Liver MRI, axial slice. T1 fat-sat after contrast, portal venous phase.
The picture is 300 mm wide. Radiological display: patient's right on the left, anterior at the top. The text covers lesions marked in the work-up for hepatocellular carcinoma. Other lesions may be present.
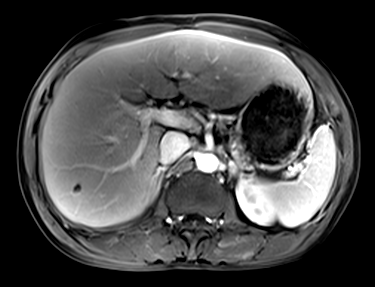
FINDINGS: There is a 14 mm segment 5 lesion. It shows subtle washout in the portal venous phase and has no enhancing capsule.
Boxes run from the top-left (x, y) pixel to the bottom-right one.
Position of the lesion: (116, 117) to (126, 129).
Summary: Reading of the full exam: LI-RADS LR-5. Diagnosed as hepatocellular carcinoma on imaging.